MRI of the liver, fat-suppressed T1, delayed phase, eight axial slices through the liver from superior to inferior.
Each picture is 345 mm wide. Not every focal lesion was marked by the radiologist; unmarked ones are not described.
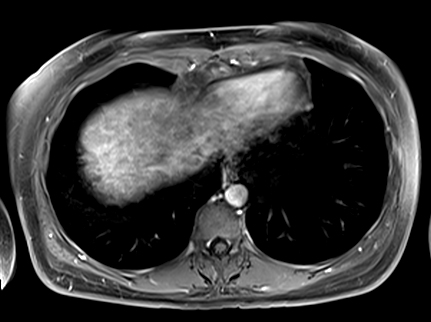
(1/8) A 1.6 cm lesion in segment 8 has nearly the same signal as the liver in the delayed phase and shows no capsule.
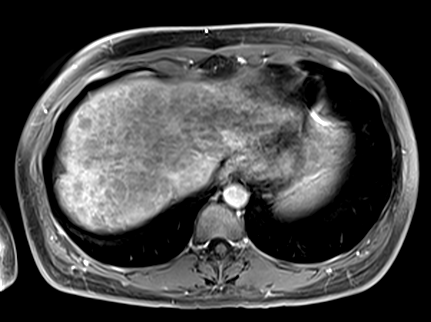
(2/8)
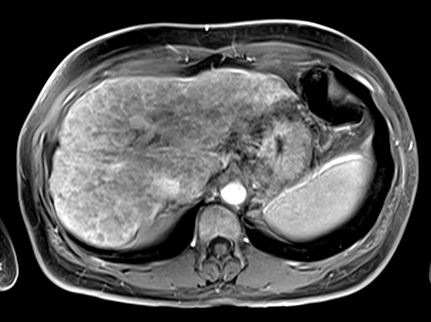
(3/8)
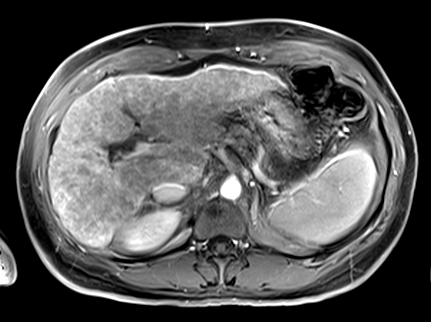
(4/8)
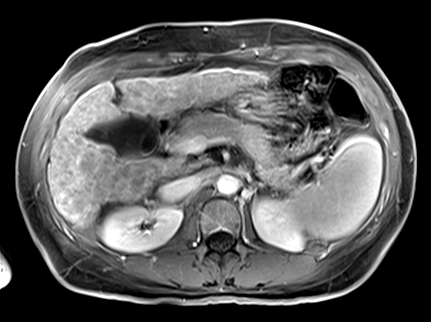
(5/8)
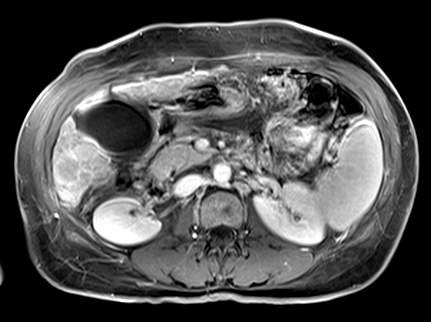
(6/8) A 2.1 cm lesion in segment 6 shows subtle washout in the delayed phase. A 1.8 cm lesion in segment 6 is about isointense to the liver in the delayed phase and shows no capsule.
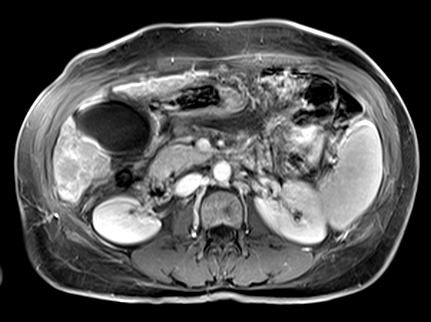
(7/8) The 21 mm lesion in segment 6 is seen again. The 18 mm lesion in segment 6 is seen again.
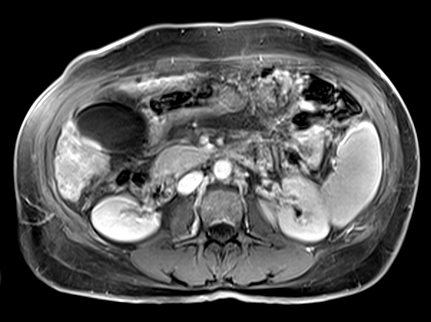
(8/8) The 18 mm lesion in segment 6 is seen again.
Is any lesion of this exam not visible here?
The 1.2 cm lesion in segment 4 has no correlate in the delayed phase. The 1.6 cm segment 5 lesion has no correlate in the delayed phase.
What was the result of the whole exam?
Five lesions marked on this exam: lesion of 1.6 cm in segment 5, LR-3, presumed dysplastic nodule; 1.2 cm segment 4 lesion, LR-3, presumed dysplastic nodule; lesion of 1.6 cm in segment 8, LR-5, HCC by imaging; 1.8 cm segment 6 lesion, LR-5, HCC by imaging; 2.1 cm segment 6 lesion, LR-5, HCC by imaging. Multiple tumors, early stage by the Barcelona criteria. The liver is cirrhotic. Background liver as recorded for the exam: extensive cirrhotic distortion and a nodular contour.